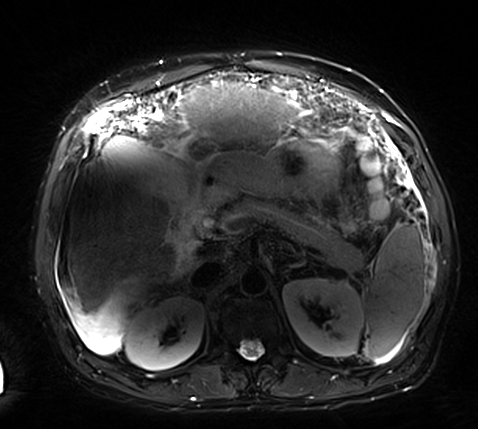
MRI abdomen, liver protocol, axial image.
T2 with fat suppression.
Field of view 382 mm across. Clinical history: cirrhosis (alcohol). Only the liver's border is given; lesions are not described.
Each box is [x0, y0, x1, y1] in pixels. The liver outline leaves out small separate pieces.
Bounding box of the liver: [73, 169, 170, 308]. A separate part of the liver in this plane: [187, 87, 296, 136].